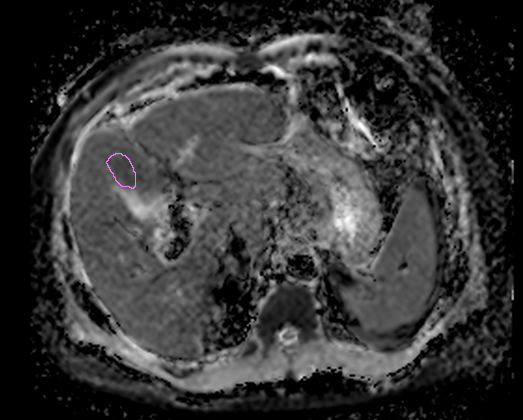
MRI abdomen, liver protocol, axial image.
Apparent diffusion coefficient map.
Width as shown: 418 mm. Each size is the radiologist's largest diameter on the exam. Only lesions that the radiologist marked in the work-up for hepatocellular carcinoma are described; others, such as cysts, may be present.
FINDINGS: There is a lesion of 32 mm in segment 4. It has a lower ADC than the liver.
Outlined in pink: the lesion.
Impression: Reading of the full exam: LI-RADS category LR-5 (definitely HCC). HCC by imaging criteria.